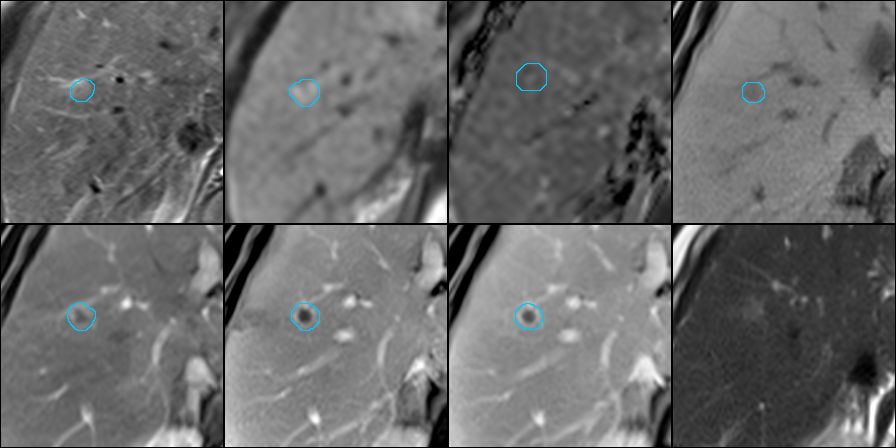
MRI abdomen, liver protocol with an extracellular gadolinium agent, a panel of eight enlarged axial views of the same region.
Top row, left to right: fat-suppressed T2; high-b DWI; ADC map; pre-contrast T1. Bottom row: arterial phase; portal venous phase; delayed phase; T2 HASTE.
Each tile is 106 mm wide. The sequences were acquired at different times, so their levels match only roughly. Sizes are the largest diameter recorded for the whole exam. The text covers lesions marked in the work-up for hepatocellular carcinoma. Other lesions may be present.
There is a 12 mm nodule in segment VIII. It is slightly brighter than the liver on T2. It is slightly brighter than the liver on high b-value diffusion. It can be seen on the ADC map. It has low signal on pre-contrast T1. It shows peripheral arterial enhancement. It is darker than the liver in the portal venous phase. It is darker than the liver in the delayed phase. An enhancing capsule was recorded for this lesion.
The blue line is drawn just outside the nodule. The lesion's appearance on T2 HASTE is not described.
Also recorded: fat in the lesion. LR-4, probably HCC. The major features alone give LR-3; ancillary features allow a step up to LR-4. Biopsy: moderately differentiated hepatocellular carcinoma.